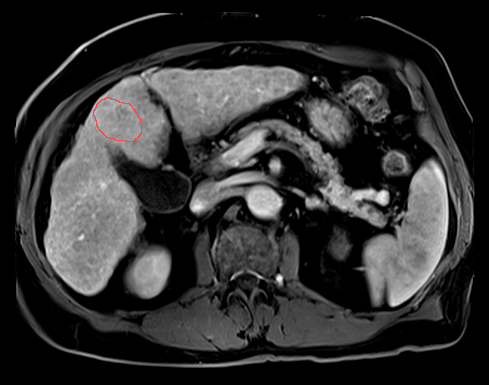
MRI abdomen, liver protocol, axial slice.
Fat-suppressed T1, portal venous phase.
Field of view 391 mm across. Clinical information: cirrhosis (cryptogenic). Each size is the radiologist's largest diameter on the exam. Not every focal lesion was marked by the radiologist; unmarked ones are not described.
This image shows a 45 mm segment 4 mass. It has nearly the same signal as the liver in the portal venous phase and shows no capsule. Washout in the portal venous phase was recorded for this lesion and is subtle at most on this image.
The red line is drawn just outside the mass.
On the whole exam it was read as LR-5, definitely HCC. Diagnosed as hepatocellular carcinoma on imaging.